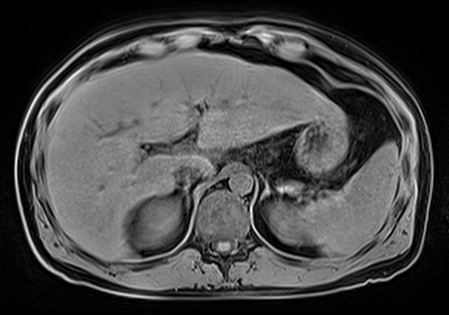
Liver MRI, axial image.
Pre-contrast T1 with fat suppression.
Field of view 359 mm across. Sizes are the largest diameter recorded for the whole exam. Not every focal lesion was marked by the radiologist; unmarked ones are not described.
IMPRESSION: This patient had no HCC. Known cirrhosis.